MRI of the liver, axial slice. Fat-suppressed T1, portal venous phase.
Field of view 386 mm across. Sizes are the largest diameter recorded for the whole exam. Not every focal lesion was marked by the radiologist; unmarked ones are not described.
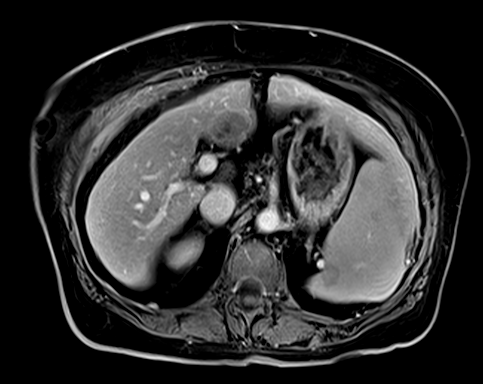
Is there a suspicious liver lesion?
A 4.4 cm lesion in segment 4 is seen. It is darker than the liver in the portal venous phase (washout). The radiologist also recorded an enhancing capsule in the portal venous phase.
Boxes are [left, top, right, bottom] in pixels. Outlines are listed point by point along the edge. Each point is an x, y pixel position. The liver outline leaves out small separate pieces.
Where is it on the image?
Outline of the lesion: 224,111 236,111 238,113 245,114 251,122 251,126 245,138 234,146 220,146 215,143 209,135 209,123 214,117.
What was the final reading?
On the whole exam it was read as LR-5 (definitely HCC). HCC by imaging criteria.
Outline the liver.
The liver lies within [89, 83, 254, 282]. Another part of it: [271, 78, 414, 230].